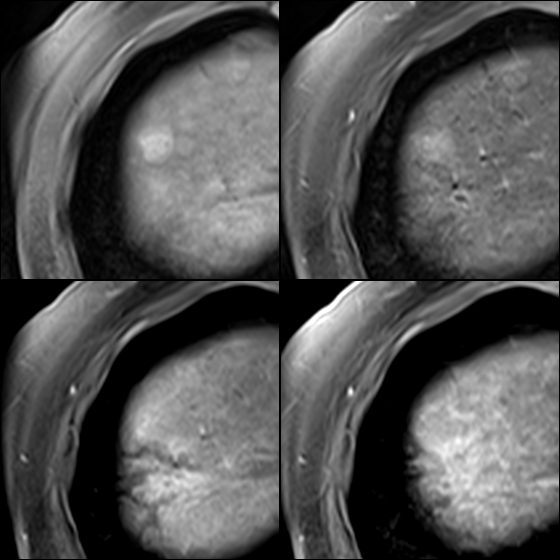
Liver MRI with an extracellular gadolinium agent, a panel of four enlarged axial views of the same region.
Top row, left to right: pre-contrast T1; arterial phase. Bottom row: portal venous phase; delayed phase.
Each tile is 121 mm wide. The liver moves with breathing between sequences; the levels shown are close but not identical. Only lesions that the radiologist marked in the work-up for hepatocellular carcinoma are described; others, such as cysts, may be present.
FINDINGS: There is a 1.6 cm lesion in segment 8. It is hyperintense on pre-contrast T1. It is brighter than the liver in the arterial phase. It has nearly the same signal as the liver in the delayed phase and shows no capsule. It cannot be told from the liver in the portal venous phase. The radiologist also recorded washout in the delayed phase, which is at most subtle on these views.
Conclusion: 1.6 cm segment 8 lesion. LI-RADS category LR-5 (definitely HCC). Diagnosed as hepatocellular carcinoma on imaging.